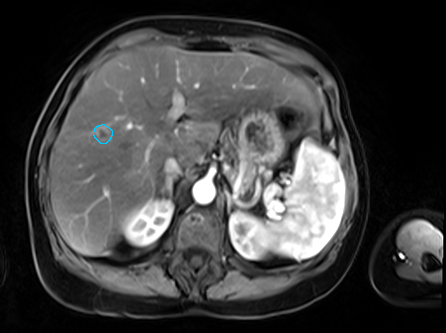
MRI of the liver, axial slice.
Arterial phase T1 with fat suppression.
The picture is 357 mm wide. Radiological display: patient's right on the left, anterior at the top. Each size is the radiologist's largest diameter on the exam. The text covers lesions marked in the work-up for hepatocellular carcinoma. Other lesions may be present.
Description: There is a 12 mm nodule in segment 8. It enhances at its periphery in the arterial phase.
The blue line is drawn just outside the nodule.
Summary: With all sequences, the radiologist's category is LR-4, probably HCC. Tissue diagnosis: moderately differentiated HCC.